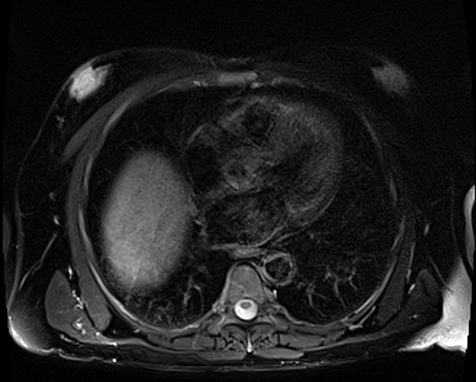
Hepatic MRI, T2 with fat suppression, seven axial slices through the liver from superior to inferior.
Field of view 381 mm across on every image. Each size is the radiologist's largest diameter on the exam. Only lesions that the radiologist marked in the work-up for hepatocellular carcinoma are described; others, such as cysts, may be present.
Image 1
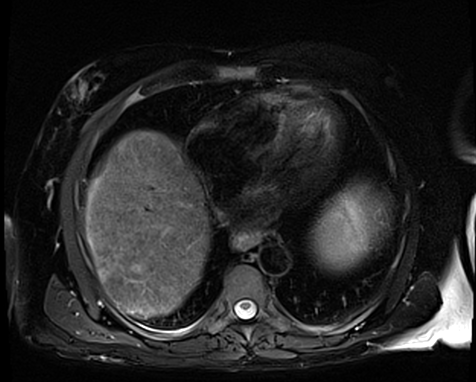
Image 2: An observation of 13 mm in segment 7 has high signal on T2.
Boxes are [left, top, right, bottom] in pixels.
Position of the observation in segment 7: [131, 264, 140, 272].
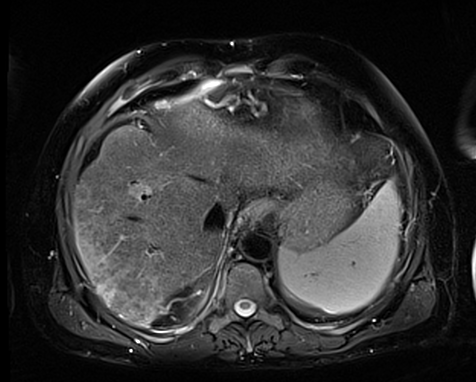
Image 3: An observation of 15 mm in segment 8 has nearly the same signal as the liver on T2. Bounding box of the 15 mm observation in segment 8: [76, 186, 87, 199].
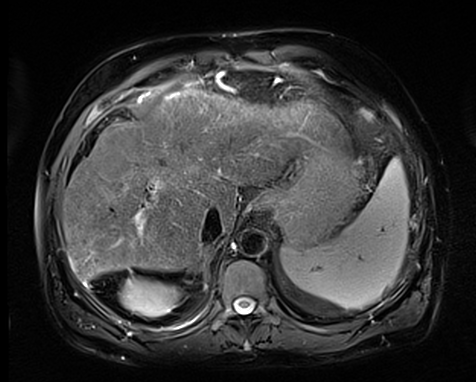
Image 4: A 28 mm segment 8 observation has nearly the same signal as the liver on T2. Bounding box of the 28 mm observation in segment 8: [103, 151, 130, 178].
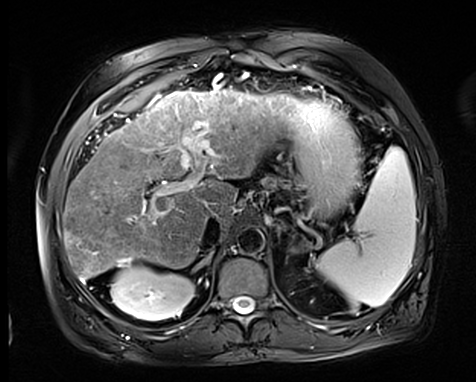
Image 5: The 28 mm observation in segment 8 is seen again. Position of the 28 mm observation in segment 8: [112, 157, 128, 179].
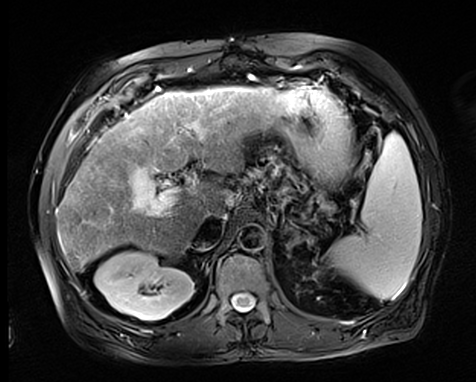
Image 6
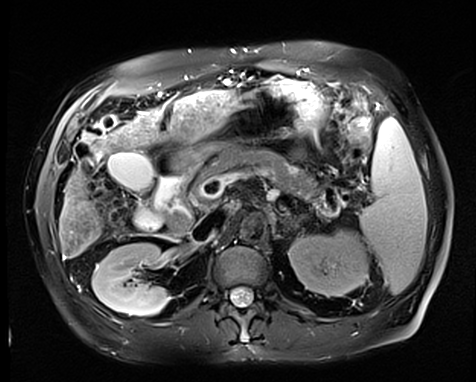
Image 7
- Impression: Marked on the whole exam (three): observation of 28 mm in segment 8, LR-5, HCC by imaging; observation of 15 mm in segment 8, LR-5, HCC by imaging; observation of 13 mm in segment 7, LR-2, hemangioma. Recorded pattern: multiple tumors; Barcelona criteria: early stage. Background: cirrhosis. Background liver as recorded for the exam: mild cirrhotic distortion and varices as a sign of portal hypertension.